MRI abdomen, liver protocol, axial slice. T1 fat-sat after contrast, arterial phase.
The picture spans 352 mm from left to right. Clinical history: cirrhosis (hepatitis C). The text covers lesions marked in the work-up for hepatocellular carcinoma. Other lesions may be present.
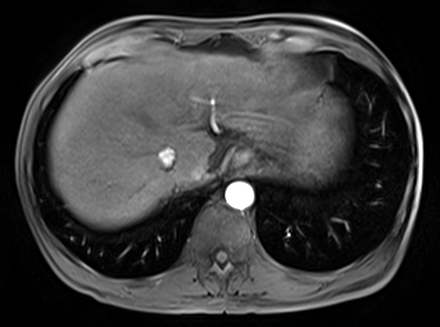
A lesion of 17 mm in segment I is seen. It shows arterial phase hyperenhancement.
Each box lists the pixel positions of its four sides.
The lesion lies within left=191, top=168, right=206, bottom=180. On the whole exam it was read as LI-RADS category LR-5 (definitely HCC). Diagnosed as hepatocellular carcinoma on imaging.